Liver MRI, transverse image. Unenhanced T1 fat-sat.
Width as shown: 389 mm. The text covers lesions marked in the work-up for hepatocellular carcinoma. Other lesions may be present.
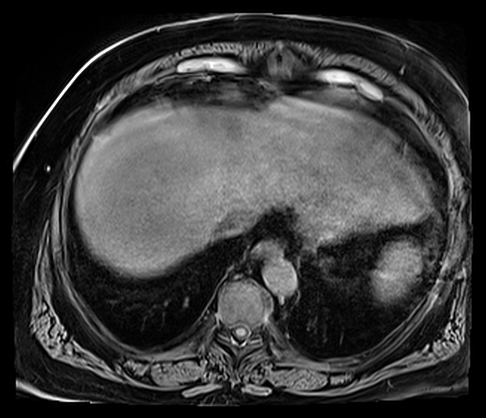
Summary: No HCC was found on this exam. Chronic liver disease without cirrhosis.